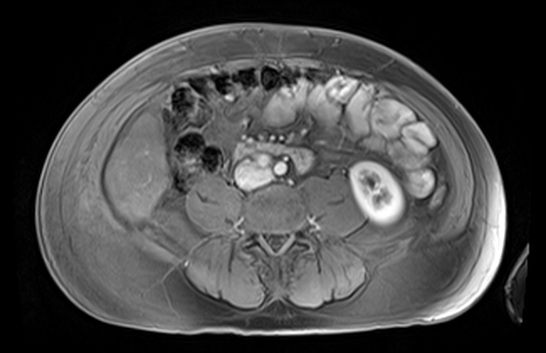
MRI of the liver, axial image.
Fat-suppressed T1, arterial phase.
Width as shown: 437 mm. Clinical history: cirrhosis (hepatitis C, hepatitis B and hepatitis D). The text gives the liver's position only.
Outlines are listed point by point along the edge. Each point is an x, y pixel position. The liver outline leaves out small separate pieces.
The outline of the liver runs through 142,109 146,109 152,116 152,120 159,137 160,148 164,154 164,203 160,207 160,211 157,216 143,223 131,224 119,213 109,200 106,192 106,185 104,183 104,175 106,173 108,155 116,142 116,138 119,137 126,126 141,112.